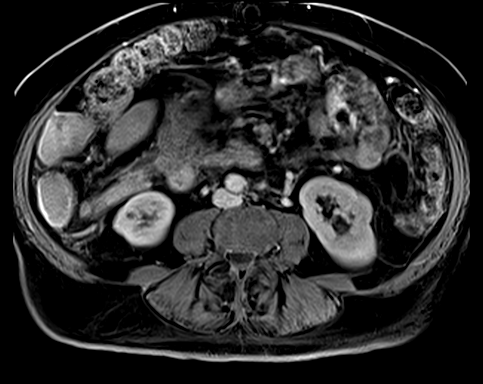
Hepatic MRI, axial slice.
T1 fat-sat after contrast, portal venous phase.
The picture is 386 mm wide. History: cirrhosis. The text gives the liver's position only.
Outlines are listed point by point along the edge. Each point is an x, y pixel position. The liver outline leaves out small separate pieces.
The outline of the liver runs through 145,105 151,105 151,113 150,120 144,132 122,147 111,147 111,138 117,126 133,110.